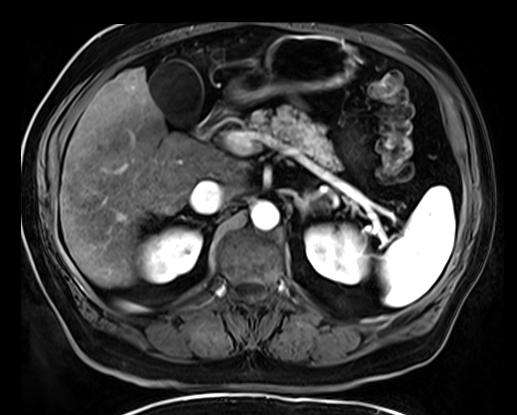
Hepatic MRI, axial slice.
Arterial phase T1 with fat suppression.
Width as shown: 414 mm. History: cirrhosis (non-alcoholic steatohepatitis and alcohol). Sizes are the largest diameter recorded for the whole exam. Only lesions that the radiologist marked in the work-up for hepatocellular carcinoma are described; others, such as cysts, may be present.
- Findings: There is a 12 mm nodule in segment 6. It is hyperenhancing in the arterial phase. This slice passes off its center.
- Impression: On the whole exam it was read as LI-RADS LR-5. HCC by imaging criteria.